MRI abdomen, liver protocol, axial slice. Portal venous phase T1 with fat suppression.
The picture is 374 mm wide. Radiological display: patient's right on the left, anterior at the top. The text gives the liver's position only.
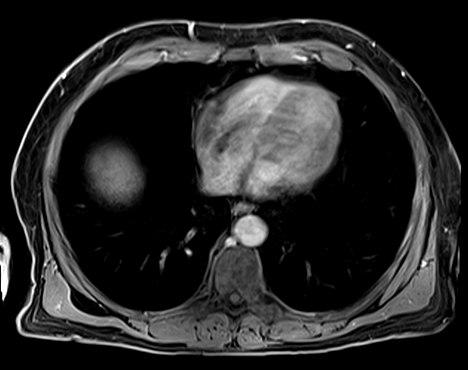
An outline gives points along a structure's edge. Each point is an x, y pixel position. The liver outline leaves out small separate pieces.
Liver outline: 110,146 119,146 128,151 137,165 139,186 136,192 126,200 111,200 98,189 93,181 93,158 98,151.